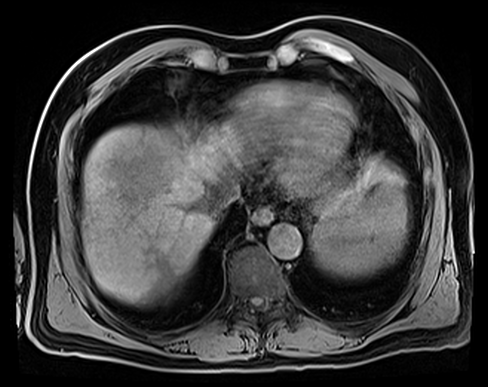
Hepatic MRI, axial slice.
Pre-contrast T1 with fat suppression.
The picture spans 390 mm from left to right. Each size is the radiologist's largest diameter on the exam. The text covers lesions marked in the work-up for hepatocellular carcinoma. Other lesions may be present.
FINDINGS: A lesion of 70 mm in segment 8 is seen. It has low signal on pre-contrast T1.
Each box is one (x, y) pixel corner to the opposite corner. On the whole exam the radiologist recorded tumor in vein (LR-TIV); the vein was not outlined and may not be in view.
The lesion lies within (93, 139) to (170, 205).
Summary: Recorded diagnosis: HCC.